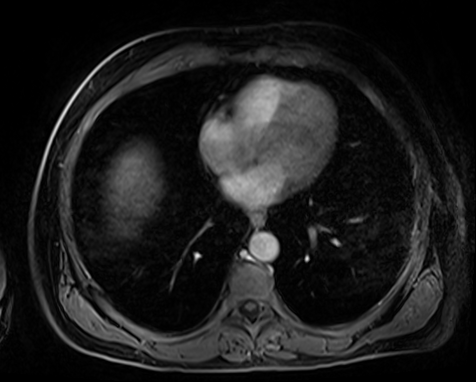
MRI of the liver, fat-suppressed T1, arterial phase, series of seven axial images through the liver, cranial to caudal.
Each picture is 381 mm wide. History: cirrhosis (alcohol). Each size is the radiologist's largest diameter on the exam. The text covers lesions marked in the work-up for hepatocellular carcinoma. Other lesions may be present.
(1/7)
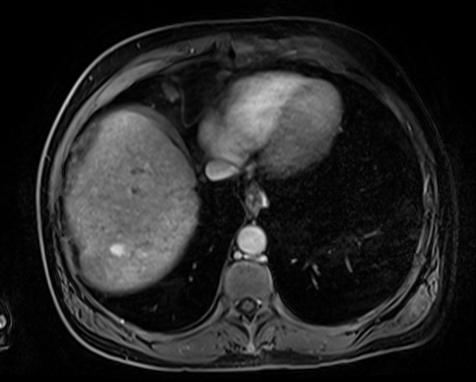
(2/7) A 13 mm nodule in segment 7 is hyperenhancing in the arterial phase.
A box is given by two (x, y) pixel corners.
The nodule in segment 7 lies within (110, 244)-(124, 257).
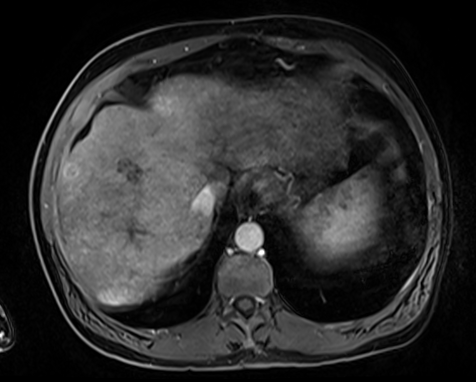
(3/7) A nodule of 15 mm in segment 8 is hyperintense in the arterial phase. Position of the 15 mm nodule in segment 8: (63, 163)-(78, 178).
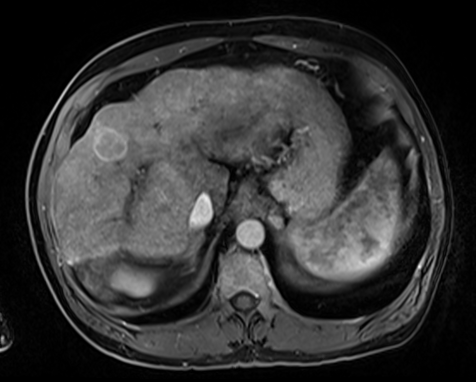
(4/7) A 28 mm segment 8 nodule is hyperintense in the arterial phase. The 28 mm nodule in segment 8 lies within (94, 126)-(126, 159).
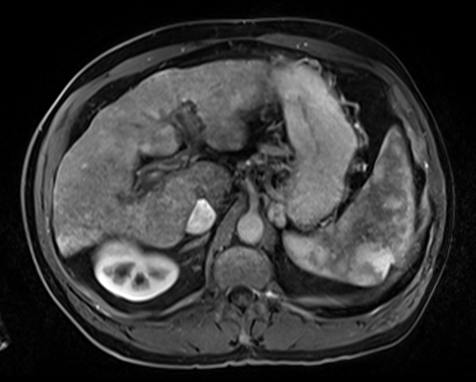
(5/7) The 28 mm nodule in segment 8 is seen again. Bounding box of the 28 mm nodule in segment 8: (98, 130)-(114, 152).
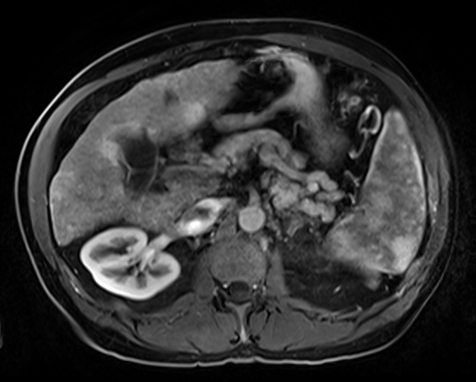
(6/7)
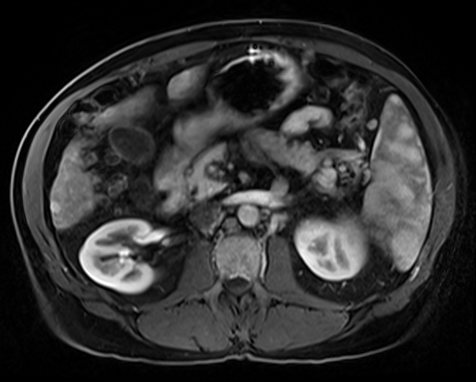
(7/7)
Marked on the whole exam (three): nodule of 15 mm in segment 8, LR-5, HCC by imaging; 13 mm nodule in segment 7, LR-2, hemangioma; nodule of 28 mm in segment 8, LR-5, HCC by imaging. Recorded pattern: multiple tumors; Barcelona criteria: early stage. Background liver as recorded for the exam: mild cirrhotic distortion and varices as a sign of portal hypertension.